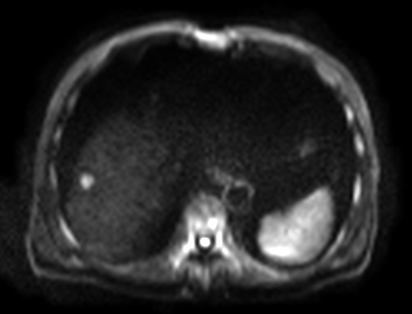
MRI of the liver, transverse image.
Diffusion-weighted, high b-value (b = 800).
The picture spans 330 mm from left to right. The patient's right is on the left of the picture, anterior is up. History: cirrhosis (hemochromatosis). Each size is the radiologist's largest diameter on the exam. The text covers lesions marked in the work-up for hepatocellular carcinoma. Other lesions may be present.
There is a 12 mm lesion in segment VII. It has high signal on high b-value diffusion.
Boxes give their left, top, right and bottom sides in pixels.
Bounding box of the lesion: left=77, top=169, right=89, bottom=185. With all sequences, the radiologist's category is LR-4, probably HCC. Recorded as a presumed dysplastic nodule; not diagnosed as HCC.